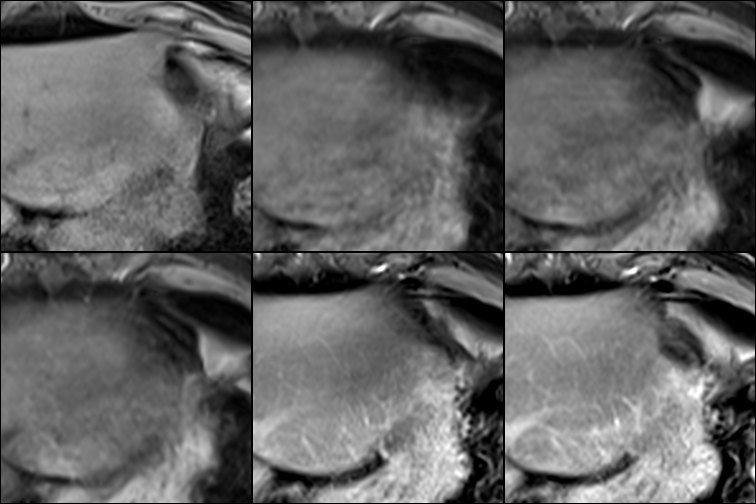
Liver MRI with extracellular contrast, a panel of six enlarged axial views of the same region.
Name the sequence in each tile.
Top row, left to right: pre-contrast T1; arterial phase, first of three in one breath-hold; arterial phase, second of three in one breath-hold. Bottom row: third of three arterial acquisitions; portal venous phase; delayed phase.
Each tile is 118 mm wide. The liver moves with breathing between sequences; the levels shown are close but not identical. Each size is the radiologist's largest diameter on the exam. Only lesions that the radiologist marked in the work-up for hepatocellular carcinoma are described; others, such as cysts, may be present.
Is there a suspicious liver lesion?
No HCC was found on this exam. No cirrhosis was recorded.